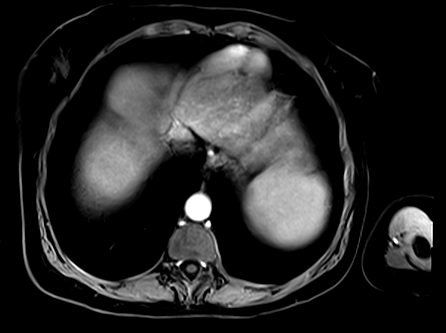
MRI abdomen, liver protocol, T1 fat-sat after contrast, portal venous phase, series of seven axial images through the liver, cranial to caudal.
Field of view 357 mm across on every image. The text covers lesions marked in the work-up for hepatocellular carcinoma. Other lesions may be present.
(1/7)
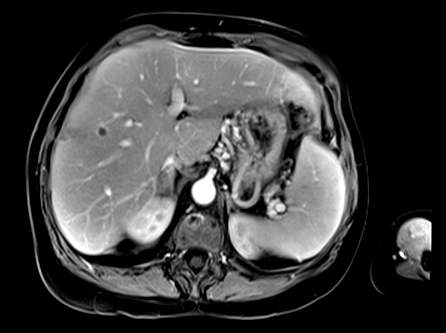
(2/7) A 12 mm lesion in segment 8 is darker than the liver in the portal venous phase.
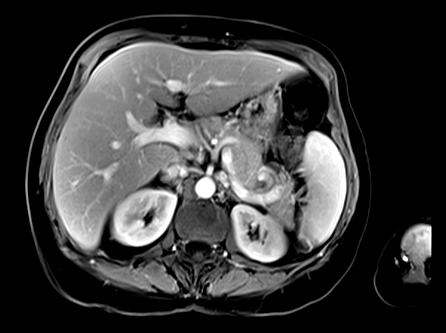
(3/7)
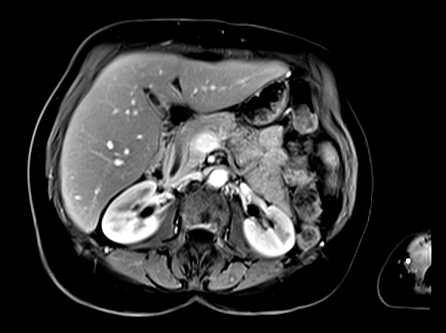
(4/7)
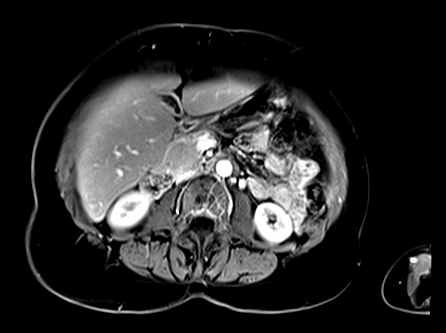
(5/7)
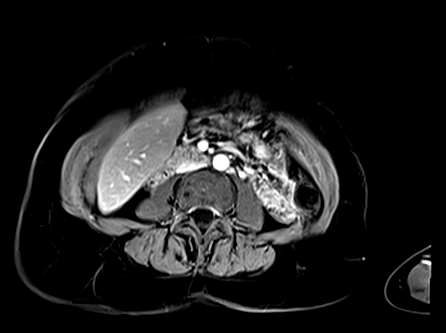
(6/7)
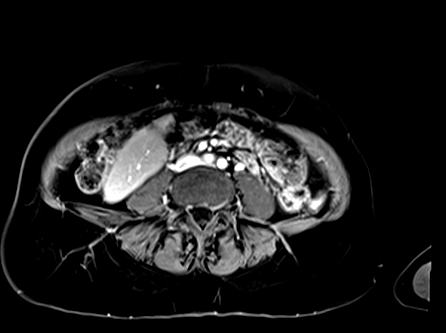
(7/7)
- Impression: Marked on the whole exam (one): lesion of 12 mm in segment 8, LR-4, biopsy-proven HCC. Single tumor, very early stage by the Barcelona criteria. The liver is cirrhotic. Background liver as recorded for the exam: mild cirrhotic distortion and varices as a sign of portal hypertension.